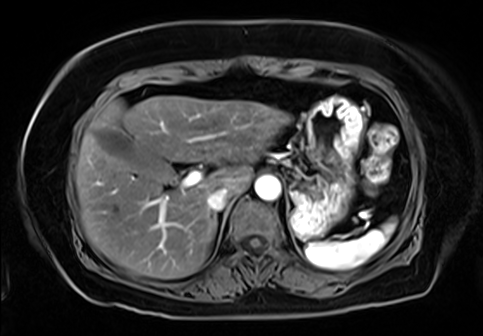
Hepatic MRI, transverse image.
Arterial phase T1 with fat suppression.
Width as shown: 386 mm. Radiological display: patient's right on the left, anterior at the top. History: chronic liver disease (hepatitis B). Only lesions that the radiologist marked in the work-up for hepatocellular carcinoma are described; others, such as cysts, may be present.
No HCC was found on this exam.
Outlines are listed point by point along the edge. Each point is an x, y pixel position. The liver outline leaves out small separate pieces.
The outline of the liver runs through (157, 96) (208, 102) (252, 102) (290, 118) (270, 135) (255, 161) (248, 164) (253, 177) (246, 188) (228, 197) (228, 188) (220, 186) (205, 199) (207, 206) (216, 212) (217, 227) (214, 236) (209, 241) (203, 259) (195, 268) (174, 274) (136, 269) (104, 251) (86, 229) (79, 196) (80, 149) (87, 132) (94, 136) (103, 151) (122, 158) (147, 177) (157, 180) (163, 194) (180, 194) (200, 184) (219, 167) (227, 169) (234, 165) (231, 161) (218, 164) (207, 160) (173, 160) (146, 147) (123, 123) (122, 129) (109, 124) (93, 125) (106, 105) (114, 100) (121, 99) (129, 111).